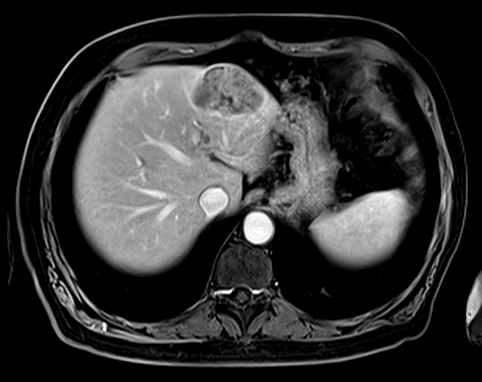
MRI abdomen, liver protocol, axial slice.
Fat-suppressed T1, portal venous phase.
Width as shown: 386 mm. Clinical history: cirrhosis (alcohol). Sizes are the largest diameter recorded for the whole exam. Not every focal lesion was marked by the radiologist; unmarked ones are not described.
Lesion of 62 mm in segments II and III. It is darker than the liver in the portal venous phase (washout). The radiologist also recorded an enhancing capsule in the portal venous phase.
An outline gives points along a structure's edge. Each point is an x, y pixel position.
The outline of the lesion runs through 219,64 241,66 245,71 254,72 262,82 265,93 254,108 254,112 244,112 229,120 221,112 199,104 200,76. Reading of the full exam: LR-5, definitely HCC. Diagnosed as hepatocellular carcinoma on imaging.